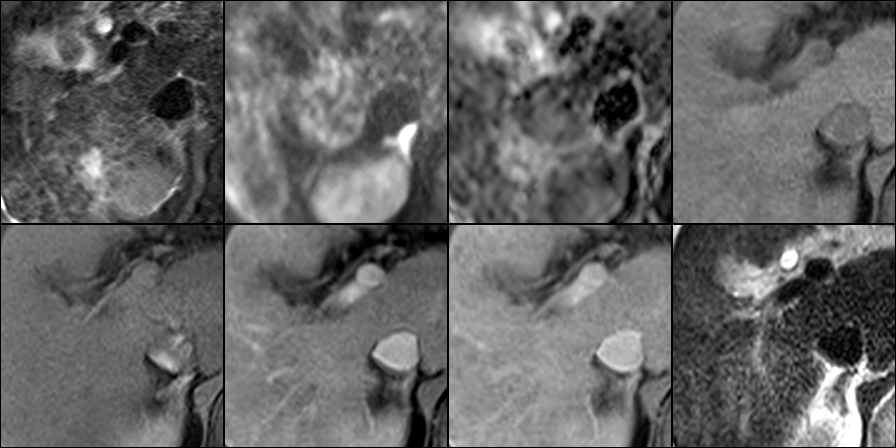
MRI of the liver with an extracellular gadolinium agent, a panel of eight enlarged axial views of the same region.
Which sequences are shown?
Tiles from left to right. Upper row: fat-suppressed T2; high-b DWI; ADC map; pre-contrast T1. Lower row: arterial phase; portal venous phase; delayed phase; T2 HASTE.
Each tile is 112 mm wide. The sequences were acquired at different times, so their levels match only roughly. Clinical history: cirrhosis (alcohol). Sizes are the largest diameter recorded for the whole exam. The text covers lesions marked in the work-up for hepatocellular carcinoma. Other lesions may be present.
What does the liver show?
No HCC was found on this exam.